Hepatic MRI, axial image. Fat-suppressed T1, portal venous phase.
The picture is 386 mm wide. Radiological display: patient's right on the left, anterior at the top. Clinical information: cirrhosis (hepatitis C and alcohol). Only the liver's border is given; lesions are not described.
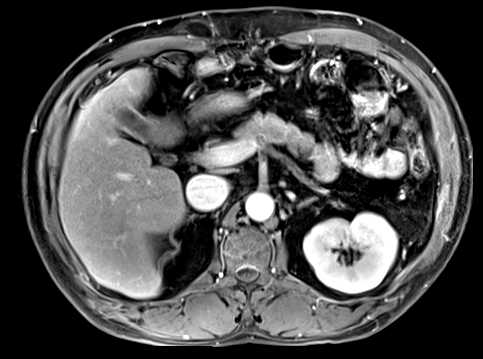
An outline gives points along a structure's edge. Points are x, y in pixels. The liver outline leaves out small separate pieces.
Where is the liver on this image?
Liver outline: (136, 70) (145, 71) (148, 74) (147, 85) (134, 100) (120, 110) (121, 115) (116, 126) (117, 133) (127, 143) (131, 143) (144, 153) (148, 160) (148, 166) (152, 170) (166, 170) (171, 172) (178, 181) (182, 198) (182, 211) (177, 222) (153, 239) (154, 259) (159, 272) (160, 283) (155, 292) (144, 295) (135, 295) (117, 288) (94, 274) (66, 228) (61, 207) (61, 191) (66, 158) (72, 136) (79, 119) (95, 99) (131, 71).